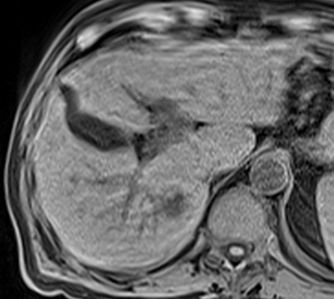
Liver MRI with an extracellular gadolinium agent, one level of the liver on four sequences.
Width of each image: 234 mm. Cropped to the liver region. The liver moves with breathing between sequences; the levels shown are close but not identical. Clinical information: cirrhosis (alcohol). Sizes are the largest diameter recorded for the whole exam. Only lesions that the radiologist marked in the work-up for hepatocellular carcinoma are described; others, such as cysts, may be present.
1. Fat-suppressed T1 before contrast. A lesion of 35 mm in segment 7 has low signal on pre-contrast T1.
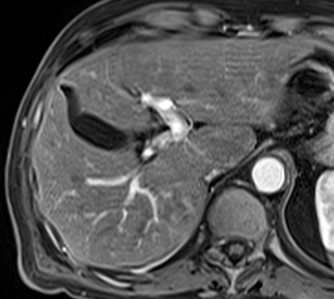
2. Fat-suppressed T1, arterial phase. The lesion is hyperenhancing in the arterial phase.
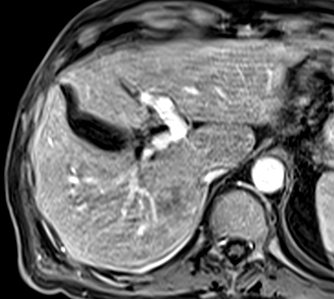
3. T1 fat-sat after contrast, portal venous phase. The lesion washes out in the portal venous phase.
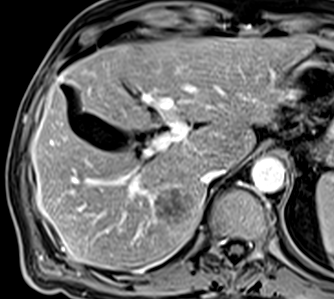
4. Delayed phase T1 with fat suppression. The lesion washes out in the delayed phase.
{"findings": "An enhancing capsule was recorded for this lesion.", "impression": "35 mm segment 7 lesion. Major features: arterial phase hyperenhancement, washout and an enhancing capsule. Further features on the exam: fat in the lesion. LI-RADS category LR-5 (definitely HCC). Biopsy: well differentiated hepatocellular carcinoma."}